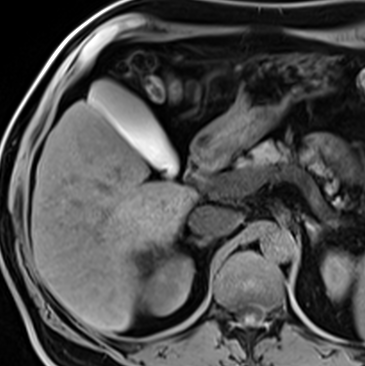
MRI of the liver with gadolinium, three matched axial images.
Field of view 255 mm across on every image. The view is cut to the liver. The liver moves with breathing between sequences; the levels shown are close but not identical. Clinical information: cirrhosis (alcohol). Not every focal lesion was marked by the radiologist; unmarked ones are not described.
Image 1 of 3: Fat-suppressed T1 before contrast.
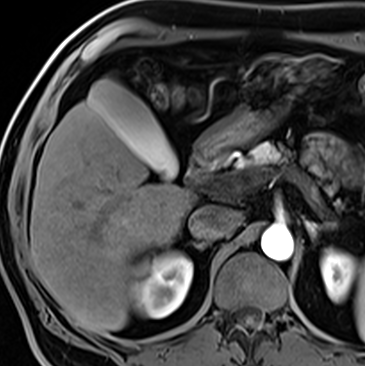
Image 2 of 3: Fat-suppressed T1, arterial phase.
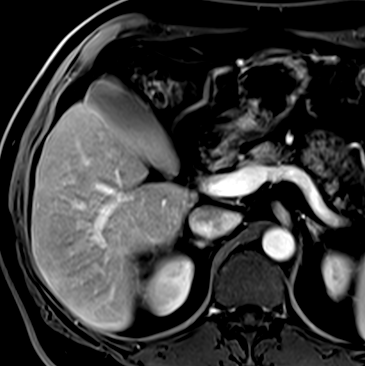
Image 3 of 3: T1 fat-sat after contrast, portal venous phase.
Impression: No HCC was found on this exam.